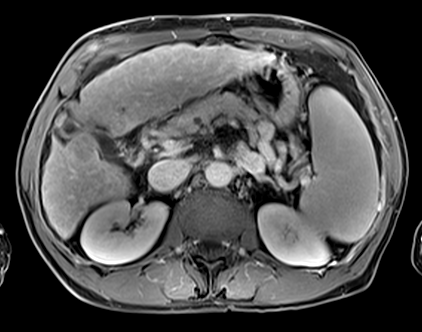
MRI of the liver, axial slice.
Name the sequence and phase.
Delayed phase T1 with fat suppression.
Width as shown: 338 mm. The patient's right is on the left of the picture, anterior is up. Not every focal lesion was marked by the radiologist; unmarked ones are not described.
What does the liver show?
A 2.9 cm nodule in segment V is seen. It washes out in the delayed phase. An enhancing capsule in the delayed phase was recorded for this lesion.